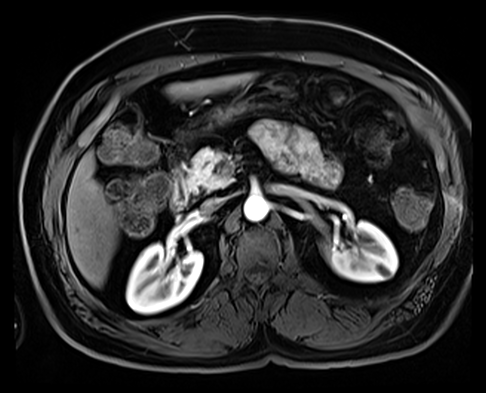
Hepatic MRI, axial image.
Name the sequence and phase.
Arterial phase T1 with fat suppression.
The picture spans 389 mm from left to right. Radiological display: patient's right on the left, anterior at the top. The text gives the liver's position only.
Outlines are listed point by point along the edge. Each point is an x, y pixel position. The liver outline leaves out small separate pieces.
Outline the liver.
The outline of the liver runs through (90, 153) (92, 160) (86, 175) (86, 181) (90, 182) (96, 188) (108, 210) (117, 219) (116, 227) (114, 229) (113, 243) (101, 278) (101, 285) (96, 285) (80, 265) (69, 242) (68, 235) (68, 212) (75, 175). Another part of it: (236, 74) (252, 74) (252, 76) (212, 92) (202, 92) (200, 94) (192, 95) (182, 101) (169, 97) (161, 92) (163, 89) (179, 83) (185, 83) (188, 81) (218, 80).